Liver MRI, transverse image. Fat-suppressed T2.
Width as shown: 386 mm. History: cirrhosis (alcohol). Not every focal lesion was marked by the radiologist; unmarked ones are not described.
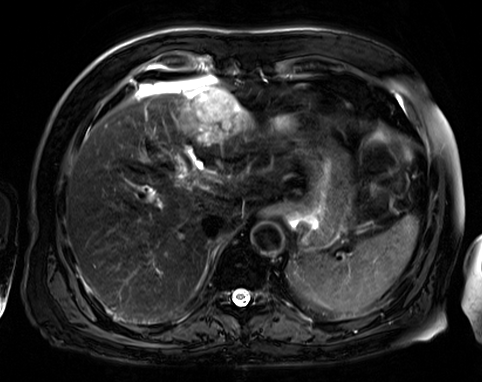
Description: There is a 62 mm lesion in segments 2 and 3. It is brighter than the liver on T2.
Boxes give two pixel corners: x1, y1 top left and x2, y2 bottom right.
Position of the lesion: x1=181 y1=89 x2=247 y2=143.